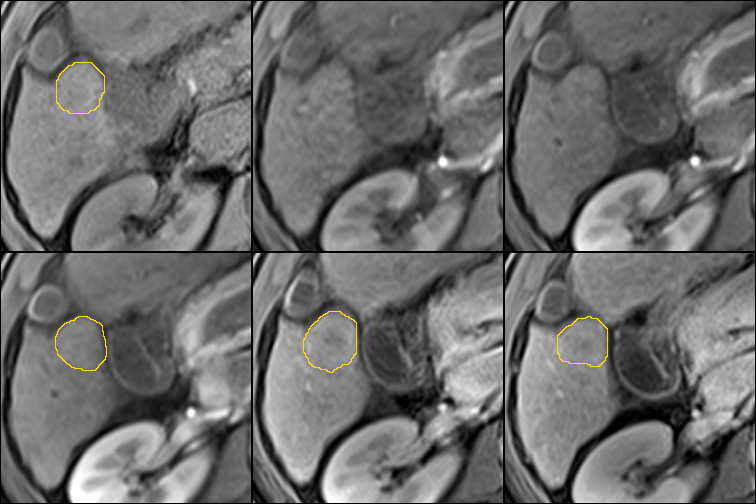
Liver MRI with an extracellular gadolinium agent, a panel of six enlarged axial views of the same region.
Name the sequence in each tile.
Top row, left to right: pre-contrast T1; first of three arterial acquisitions; second of three arterial acquisitions. Bottom row: third of three arterial acquisitions; portal venous phase; delayed phase.
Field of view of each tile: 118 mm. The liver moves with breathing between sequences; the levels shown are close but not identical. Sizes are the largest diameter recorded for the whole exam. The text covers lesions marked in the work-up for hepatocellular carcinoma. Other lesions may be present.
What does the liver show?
This image shows a 2.9 cm nodule in segment 5. It has nearly the same signal as the liver on pre-contrast T1. It is brighter than the liver in the arterial phase. It is partly darker than the liver in the portal venous phase (subtle washout) and has an enhancing capsule. It is about isointense to the liver in the delayed phase.
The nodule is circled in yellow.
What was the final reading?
2.9 cm nodule in segment 5. LI-RADS LR-5. Biopsy showed well differentiated hepatocellular carcinoma.